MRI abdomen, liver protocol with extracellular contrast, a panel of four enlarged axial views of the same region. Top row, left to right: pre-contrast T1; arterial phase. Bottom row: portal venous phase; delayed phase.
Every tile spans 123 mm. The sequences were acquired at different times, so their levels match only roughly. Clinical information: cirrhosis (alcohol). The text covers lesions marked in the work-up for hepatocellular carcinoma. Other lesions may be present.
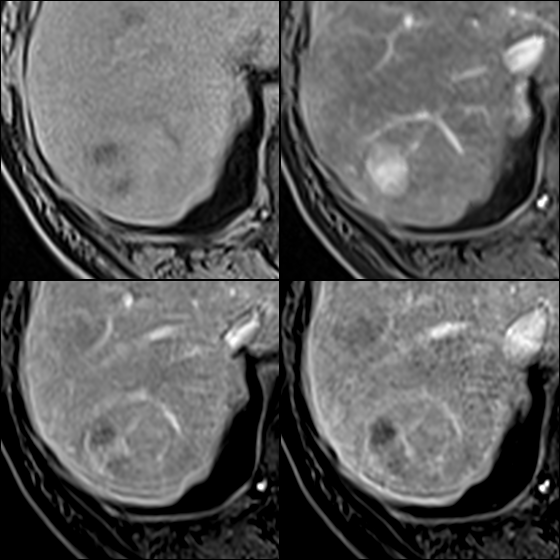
Findings: This image shows a lesion of 30 mm in segment 7. It is hyperenhancing in the arterial phase. It is darker than the liver in the portal venous phase (washout). It washes out in the delayed phase. The radiologist also recorded an enhancing capsule.
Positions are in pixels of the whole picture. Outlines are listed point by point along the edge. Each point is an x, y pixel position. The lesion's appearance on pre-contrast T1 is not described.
Outline of the lesion on the delayed phase tile: 377,416 382,416 404,433 405,450 415,460 415,466 409,472 387,472 371,456 370,426.
Impression: 30 mm segment 7 lesion. Also recorded: fat in the lesion. LR-5 (definitely HCC). HCC by imaging criteria.